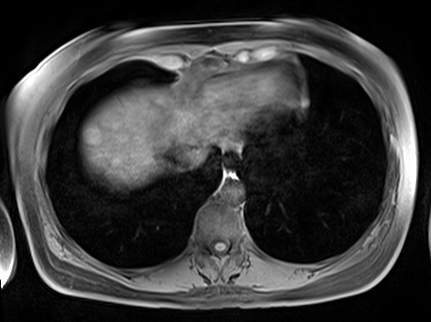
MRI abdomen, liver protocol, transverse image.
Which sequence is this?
Pre-contrast T1 with fat suppression.
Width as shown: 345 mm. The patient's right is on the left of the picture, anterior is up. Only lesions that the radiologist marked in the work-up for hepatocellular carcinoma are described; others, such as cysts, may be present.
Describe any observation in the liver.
This image shows a 16 mm segment 8 observation. It is slightly brighter than the liver on pre-contrast T1.
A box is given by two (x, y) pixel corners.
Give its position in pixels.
Position of the observation: (86, 130)-(101, 144).
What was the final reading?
On the whole exam it was read as LI-RADS category LR-5 (definitely HCC). HCC by imaging criteria.